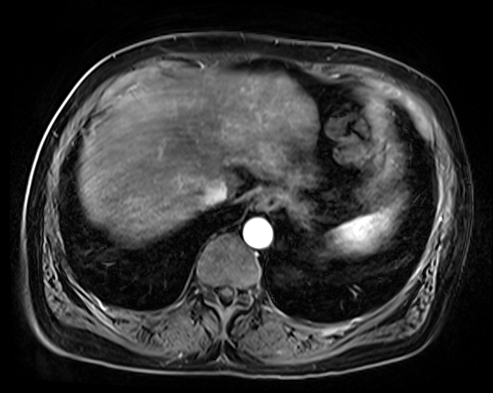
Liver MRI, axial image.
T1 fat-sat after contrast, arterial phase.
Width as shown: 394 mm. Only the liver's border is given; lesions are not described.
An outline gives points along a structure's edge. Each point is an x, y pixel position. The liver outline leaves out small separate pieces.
The outline of the liver runs through 184,71 275,75 285,77 293,81 305,96 313,112 316,128 315,137 305,151 294,156 270,177 261,176 244,165 230,165 229,170 236,177 238,184 232,189 232,192 229,195 229,187 222,179 219,177 210,177 206,179 197,190 196,194 204,205 202,209 177,220 162,231 146,238 118,239 106,228 100,219 94,217 86,196 85,160 92,136 106,114 138,88 164,76.